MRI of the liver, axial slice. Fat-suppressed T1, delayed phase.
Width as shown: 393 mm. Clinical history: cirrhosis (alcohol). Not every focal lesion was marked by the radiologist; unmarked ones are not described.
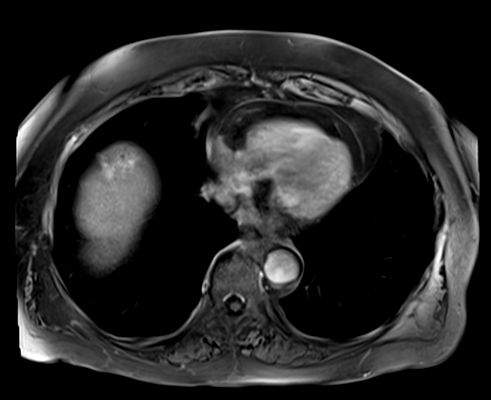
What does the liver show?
57 mm lesion in segment VIII. It is partly darker than the liver in the delayed phase (subtle washout). It is cut away from its widest part here. An enhancing capsule in the delayed phase was recorded for this lesion.
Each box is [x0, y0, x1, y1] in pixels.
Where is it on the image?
The lesion lies within [104, 147, 135, 178].
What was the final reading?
On the whole exam it was read as LI-RADS category LR-5 (definitely HCC). HCC by imaging criteria.